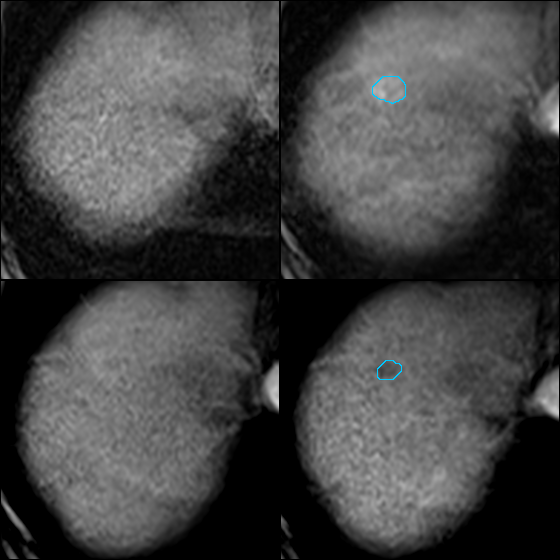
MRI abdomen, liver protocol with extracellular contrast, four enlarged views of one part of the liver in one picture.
Top row, left to right: pre-contrast T1; arterial phase. Bottom row: portal venous phase; delayed phase.
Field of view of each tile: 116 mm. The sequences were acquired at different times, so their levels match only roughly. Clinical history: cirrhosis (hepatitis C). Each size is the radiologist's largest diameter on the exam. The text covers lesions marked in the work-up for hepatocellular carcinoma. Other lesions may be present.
Reading: There is a lesion of 14 mm in segment VIII. It enhances more than the liver in the arterial phase. It is darker than the liver in the delayed phase (washout). It has no correlate on pre-contrast T1 or in the portal venous phase.
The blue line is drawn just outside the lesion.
Summary: Lesion of 14 mm in segment VIII. Major features: arterial phase hyperenhancement and washout. LI-RADS category LR-4 (probably HCC). The major features alone would give LR-5; the radiologist chose one step lower. Recorded as a presumed dysplastic nodule; not diagnosed as HCC.